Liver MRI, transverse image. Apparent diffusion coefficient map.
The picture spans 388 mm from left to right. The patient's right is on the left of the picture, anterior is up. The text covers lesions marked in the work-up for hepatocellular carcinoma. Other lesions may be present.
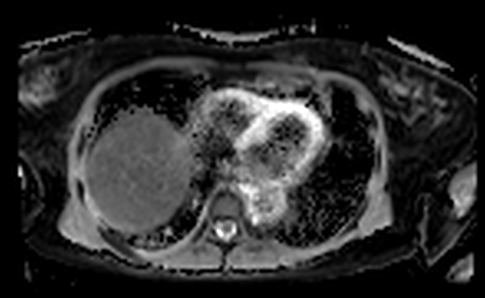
{"impression": "This patient had no HCC. No cirrhosis was recorded."}